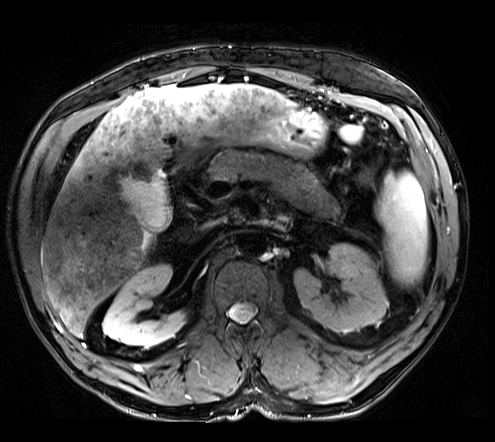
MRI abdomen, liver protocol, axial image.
T2 fat-sat.
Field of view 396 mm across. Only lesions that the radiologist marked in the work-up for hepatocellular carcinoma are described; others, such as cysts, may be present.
IMPRESSION: No hepatocellular carcinoma was diagnosed in this patient. Background: cirrhosis.